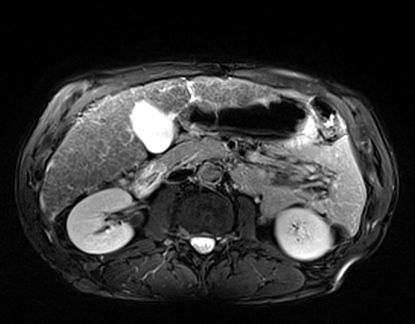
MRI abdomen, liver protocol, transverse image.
T2 with fat suppression.
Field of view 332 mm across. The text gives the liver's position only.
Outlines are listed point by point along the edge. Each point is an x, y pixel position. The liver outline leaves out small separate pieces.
Liver outline: 198,77 246,83 248,85 267,89 271,94 242,102 216,102 208,101 200,97 194,97 169,111 150,97 138,99 133,104 129,112 128,126 133,139 142,146 143,155 140,160 132,163 127,168 120,169 94,183 88,184 71,195 56,212 47,212 44,203 44,187 48,172 51,168 51,163 70,133 85,115 112,96 130,89 134,89 139,86 153,85 155,83 165,83 171,80 182,80 187,82.